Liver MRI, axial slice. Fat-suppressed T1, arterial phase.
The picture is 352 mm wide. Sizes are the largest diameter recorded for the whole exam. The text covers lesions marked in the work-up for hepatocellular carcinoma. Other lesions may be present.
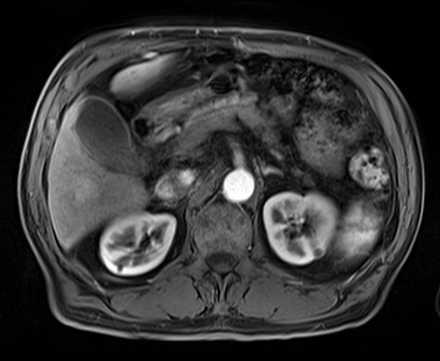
Description: There is an observation of 30 mm in segment V. It enhances more than the liver in the arterial phase. This slice passes off its center.
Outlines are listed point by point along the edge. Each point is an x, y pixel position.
Outline of the observation: (78, 179) (87, 179) (92, 181) (95, 184) (97, 196) (86, 197) (82, 203) (76, 203) (77, 194) (75, 192) (75, 183).